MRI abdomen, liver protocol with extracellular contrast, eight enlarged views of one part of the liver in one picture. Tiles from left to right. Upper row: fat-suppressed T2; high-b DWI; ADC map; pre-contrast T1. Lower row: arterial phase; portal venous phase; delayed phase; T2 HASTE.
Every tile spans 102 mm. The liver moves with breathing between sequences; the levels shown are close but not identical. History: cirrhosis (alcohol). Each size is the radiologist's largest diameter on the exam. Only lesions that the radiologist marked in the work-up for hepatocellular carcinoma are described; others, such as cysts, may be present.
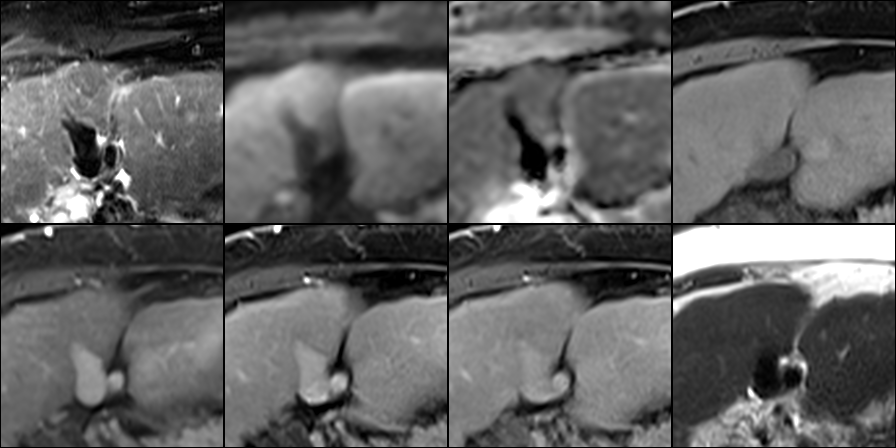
A 1.6 cm nodule in segment III is seen. It is slightly brighter than the liver on T2. It is mildly hyperintense on high b-value diffusion. It is visible on the ADC map. It has nearly the same signal as the liver on pre-contrast T1. It is brighter than the liver in the arterial phase. It does not wash out in the portal venous phase and shows no capsule. It does not wash out in the delayed phase.
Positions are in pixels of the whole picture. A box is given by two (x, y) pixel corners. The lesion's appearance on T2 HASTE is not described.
On the portal venous phase tile, the nodule lies within (353, 359)-(383, 382). LI-RADS category LR-4 (probably HCC). The major features alone give LR-3; ancillary features allow a step up to LR-4. Biopsy: moderately differentiated hepatocellular carcinoma.